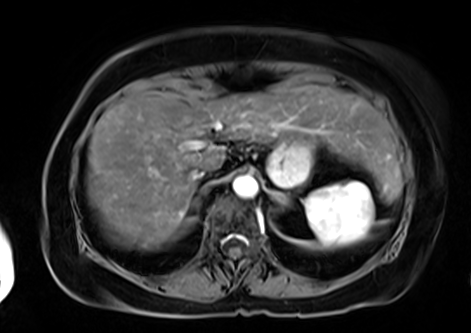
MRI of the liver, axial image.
T1 fat-sat after contrast, arterial phase.
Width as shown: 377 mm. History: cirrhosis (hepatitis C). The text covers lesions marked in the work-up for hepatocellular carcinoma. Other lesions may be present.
Reading: There is an observation of 16 mm in segment 8. It is hyperenhancing in the arterial phase.
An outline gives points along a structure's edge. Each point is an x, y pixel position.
The outline of the observation runs through (150, 167) (155, 167) (159, 171) (158, 178) (152, 179) (148, 176).
Impression: Recorded as hepatocellular carcinoma.